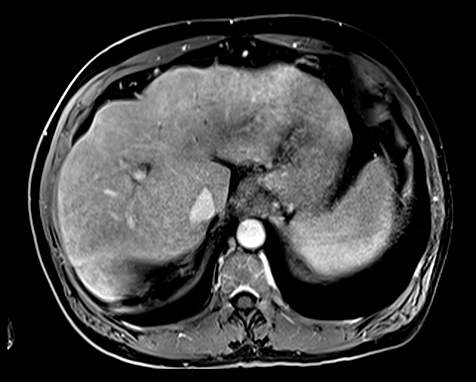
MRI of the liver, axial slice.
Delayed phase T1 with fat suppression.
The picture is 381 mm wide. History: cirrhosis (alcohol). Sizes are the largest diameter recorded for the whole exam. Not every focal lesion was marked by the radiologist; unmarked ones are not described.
Reading: This image shows a 28 mm lesion in segment VIII. It does not wash out in the delayed phase and has an enhancing capsule.
Summary: With all sequences, the radiologist's category is LI-RADS LR-5. Diagnosed as hepatocellular carcinoma on imaging.